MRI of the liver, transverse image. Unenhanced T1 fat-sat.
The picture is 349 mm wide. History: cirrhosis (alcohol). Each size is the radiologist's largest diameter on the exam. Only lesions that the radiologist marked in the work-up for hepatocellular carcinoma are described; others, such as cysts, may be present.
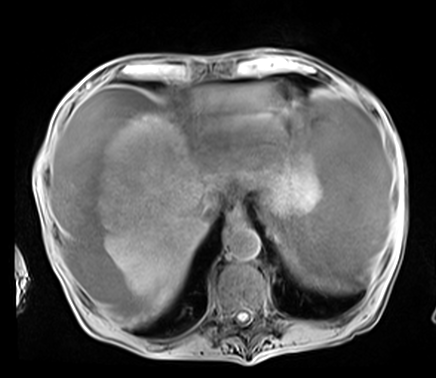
No HCC was found on this exam.